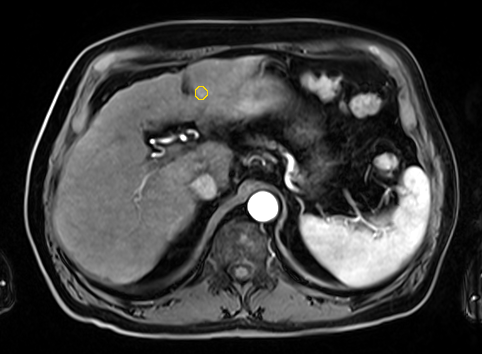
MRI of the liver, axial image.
Fat-suppressed T1, arterial phase.
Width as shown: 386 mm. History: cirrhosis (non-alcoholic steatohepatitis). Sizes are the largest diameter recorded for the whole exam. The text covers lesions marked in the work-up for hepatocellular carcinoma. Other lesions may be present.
A nodule of 1.0 cm in segment 3 is seen. It enhances more than the liver in the arterial phase. It is cut away from its widest part here.
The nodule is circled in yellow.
On the whole exam it was read as LI-RADS LR-5. HCC by imaging criteria.